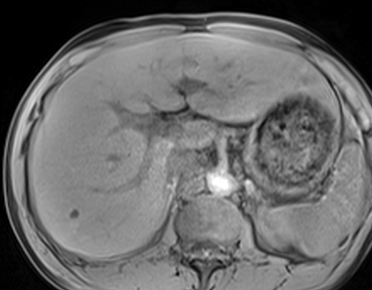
Hepatic MRI with an extracellular gadolinium agent, four matched axial images.
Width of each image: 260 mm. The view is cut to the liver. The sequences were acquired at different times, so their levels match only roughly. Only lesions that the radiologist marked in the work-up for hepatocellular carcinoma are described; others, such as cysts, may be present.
(1/4) Fat-suppressed T1 before contrast. A lesion of 12 mm in segment 2 is darker than the liver on pre-contrast T1.
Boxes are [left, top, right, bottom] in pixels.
Bounding box of the lesion in segment 2: [186, 57, 197, 66].
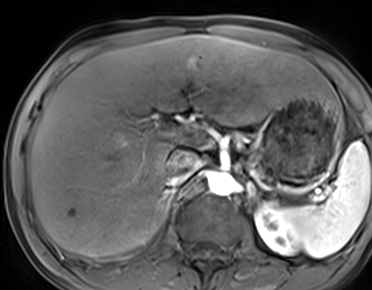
(2/4) T1 fat-sat after contrast, arterial phase. The lesion in segment 2 enhances more than the liver in the arterial phase. The lesion in segment 2 lies within [188, 57, 198, 69].
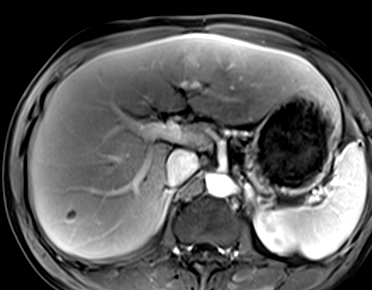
(3/4) T1 fat-sat after contrast, portal venous phase. The lesion in segment 2 is brighter than the liver in the portal venous phase and shows no capsule. Position of the lesion in segment 2: [187, 55, 197, 65].
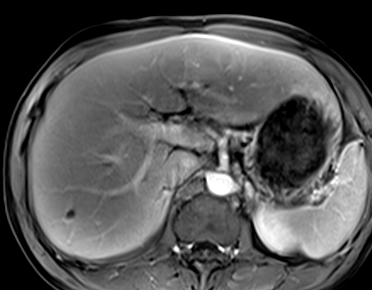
(4/4) Delayed phase T1 with fat suppression. The lesion in segment 2 has nearly the same signal as the liver in the delayed phase. Bounding box of the lesion in segment 2: [187, 60, 194, 67].
- Findings: The radiologist also recorded washout, which is at most subtle on these images.
- Impression: 12 mm segment 2 lesion. LI-RADS LR-5. Diagnosed as hepatocellular carcinoma on imaging. A further 14 mm segment 5 lesion is also in view (LR-5, HCC by imaging).